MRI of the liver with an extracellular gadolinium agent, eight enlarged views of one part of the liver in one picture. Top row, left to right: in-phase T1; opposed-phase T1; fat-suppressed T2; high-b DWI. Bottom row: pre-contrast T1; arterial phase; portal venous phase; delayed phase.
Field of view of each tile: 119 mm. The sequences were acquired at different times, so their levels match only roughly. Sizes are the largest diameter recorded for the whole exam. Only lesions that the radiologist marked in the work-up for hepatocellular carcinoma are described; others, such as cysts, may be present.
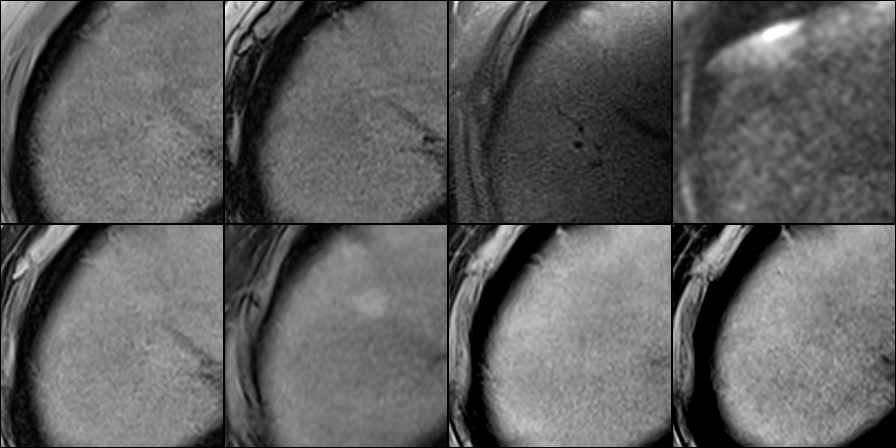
Description: This image shows a 15 mm segment 8 observation. It is mildly hyperintense on pre-contrast T1. It is hyperenhancing in the arterial phase. It is not visible on T2, on high b-value diffusion, in the portal venous phase or in the delayed phase.
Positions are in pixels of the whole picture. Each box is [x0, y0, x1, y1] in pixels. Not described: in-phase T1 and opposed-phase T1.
Position of the observation on the pre-contrast T1 tile: [137, 292, 163, 315].
Conclusion: Observation of 15 mm in segment 8. Major features: arterial phase hyperenhancement. LR-3, intermediate probability of malignancy. The radiologist's working diagnosis was a dysplastic nodule.